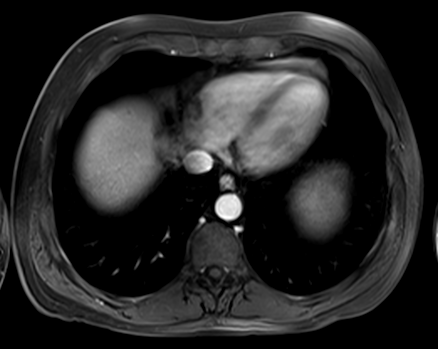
Liver MRI, transverse image.
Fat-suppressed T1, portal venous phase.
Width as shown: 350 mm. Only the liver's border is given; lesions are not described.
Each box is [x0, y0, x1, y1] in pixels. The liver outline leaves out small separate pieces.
The liver lies within [77, 101, 160, 210].